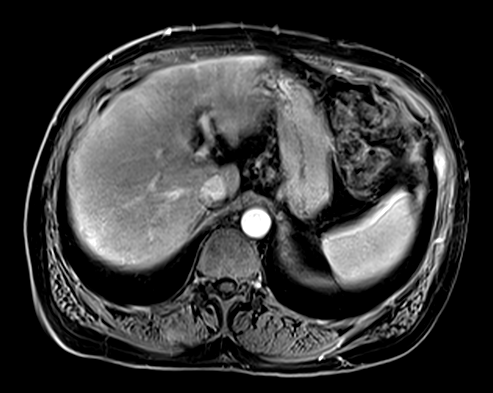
MRI abdomen, liver protocol, axial image.
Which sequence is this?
Fat-suppressed T1, delayed phase.
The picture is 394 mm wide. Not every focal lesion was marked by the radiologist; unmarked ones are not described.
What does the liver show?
This image shows a 35 mm observation in segment 8. It is brighter than the liver in the delayed phase and shows no capsule. Washout in the delayed phase was recorded for this lesion but is not obvious on this image.